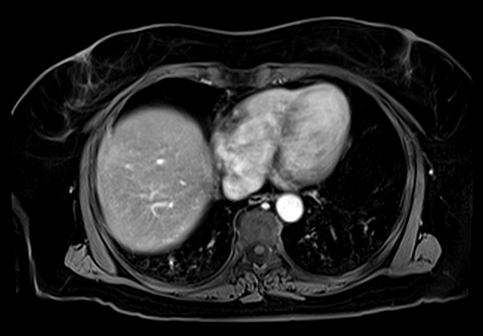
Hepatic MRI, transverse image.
T1 fat-sat after contrast, portal venous phase.
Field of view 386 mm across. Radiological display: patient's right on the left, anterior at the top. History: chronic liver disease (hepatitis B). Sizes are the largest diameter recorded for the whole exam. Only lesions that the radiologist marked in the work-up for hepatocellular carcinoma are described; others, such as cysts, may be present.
Conclusion: No hepatocellular carcinoma was diagnosed in this patient.
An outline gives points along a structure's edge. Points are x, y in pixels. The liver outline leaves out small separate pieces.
Liver outline: (144, 109) (170, 109) (172, 111) (180, 112) (194, 121) (199, 129) (202, 144) (205, 148) (206, 155) (209, 160) (209, 167) (211, 169) (211, 188) (209, 190) (208, 202) (196, 224) (184, 239) (178, 243) (160, 249) (139, 249) (131, 245) (127, 245) (112, 229) (106, 217) (100, 198) (100, 163) (102, 160) (102, 150) (106, 141) (112, 134) (112, 131) (123, 120) (129, 115).